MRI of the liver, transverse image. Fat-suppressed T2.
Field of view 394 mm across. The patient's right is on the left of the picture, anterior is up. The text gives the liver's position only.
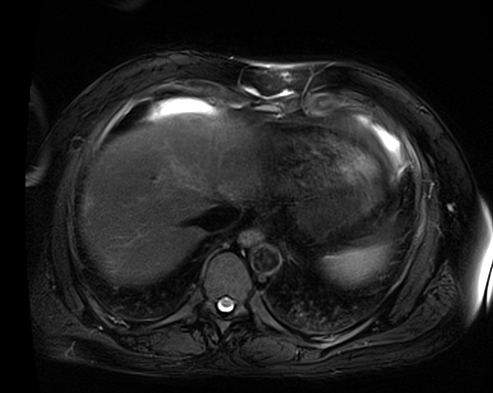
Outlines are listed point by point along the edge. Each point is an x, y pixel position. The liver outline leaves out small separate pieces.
The liver's border passes through (161, 123) (231, 124) (244, 132) (257, 145) (261, 151) (262, 169) (253, 187) (245, 195) (230, 196) (228, 198) (211, 201) (204, 204) (190, 216) (191, 221) (197, 229) (197, 236) (190, 247) (167, 262) (157, 271) (144, 276) (133, 276) (131, 274) (121, 273) (112, 269) (103, 260) (94, 246) (88, 230) (88, 187) (93, 174) (103, 158) (125, 138) (139, 130) (147, 129) (150, 126).